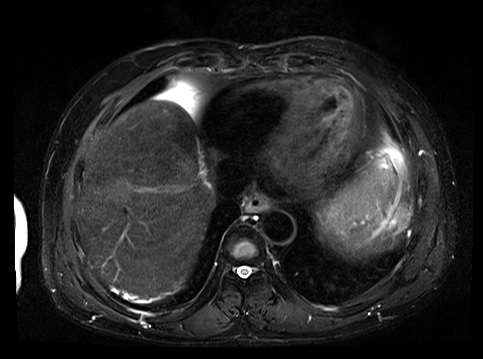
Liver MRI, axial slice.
T2 fat-sat.
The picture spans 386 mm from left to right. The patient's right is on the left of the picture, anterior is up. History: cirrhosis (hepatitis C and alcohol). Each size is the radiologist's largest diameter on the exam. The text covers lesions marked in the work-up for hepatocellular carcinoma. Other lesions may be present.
FINDINGS: There is a lesion of 37 mm in segment 8. It is mildly hyperintense on T2. This slice passes off its center.
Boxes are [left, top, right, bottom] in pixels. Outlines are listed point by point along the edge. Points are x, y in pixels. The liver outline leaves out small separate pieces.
Position of the lesion: [106, 175, 135, 204].
Impression: Reading of the full exam: LI-RADS LR-5. Biopsy showed moderately differentiated hepatocellular carcinoma.
The outline of the liver runs through 146,103 172,104 177,106 188,116 194,127 196,173 211,197 211,206 197,238 194,258 187,275 168,288 152,294 144,294 119,287 113,281 100,275 93,264 89,248 85,242 82,231 83,187 93,154 101,139 117,118 133,108.